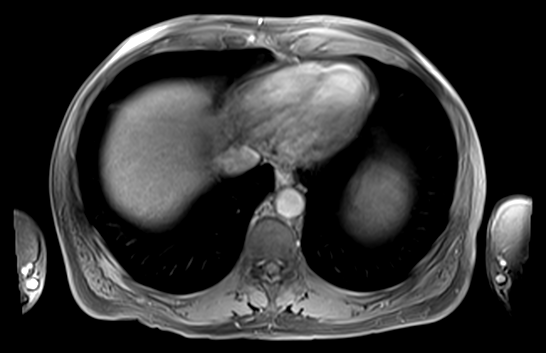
MRI of the liver, fat-suppressed T1, delayed phase, series of nine axial images through the liver, cranial to caudal.
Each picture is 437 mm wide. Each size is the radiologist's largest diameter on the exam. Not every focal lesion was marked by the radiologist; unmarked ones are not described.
(1/9)
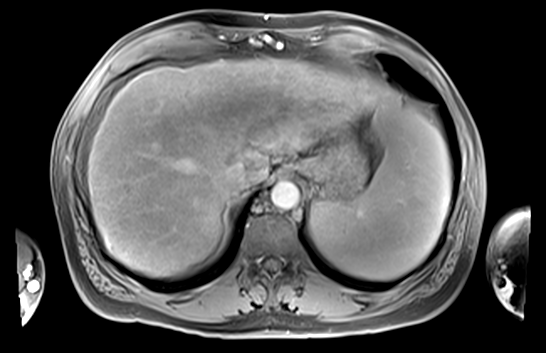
(2/9) An 18 mm nodule in segment 7 shows subtle washout in the delayed phase.
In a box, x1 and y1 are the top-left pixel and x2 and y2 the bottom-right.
The 18 mm nodule in segment 7 lies within x1=121 y1=182 x2=140 y2=197.
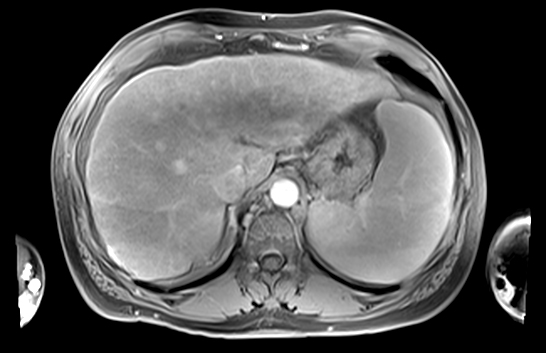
(3/9) A 13 mm segment 7 nodule has nearly the same signal as the liver in the delayed phase and has an enhancing capsule. The 13 mm nodule in segment 7 lies within x1=108 y1=237 x2=115 y2=246. The 18 mm nodule in segment 7 is seen again. The 18 mm nodule in segment 7 lies within x1=124 y1=185 x2=133 y2=196. A 12 mm segment 4 nodule shows washout in the delayed phase. The nodule in segment 4 lies within x1=176 y1=101 x2=189 y2=113.
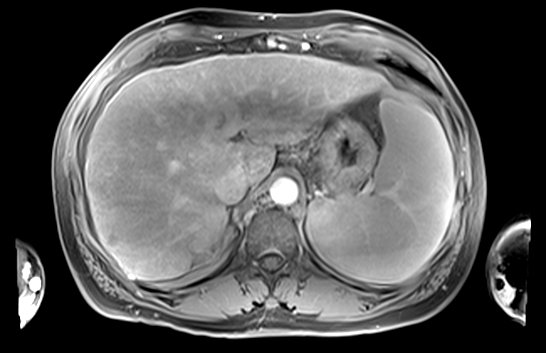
(4/9) The 13 mm nodule in segment 7 is seen again. Position of the 13 mm nodule in segment 7: x1=106 y1=235 x2=118 y2=246.
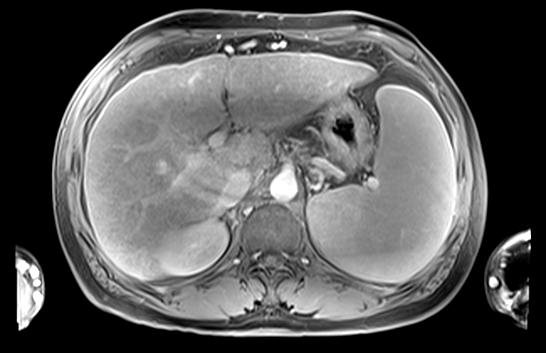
(5/9)
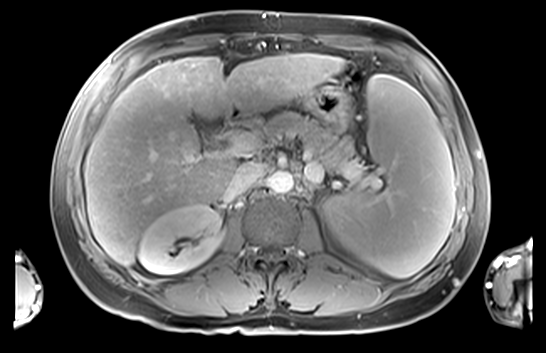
(6/9)
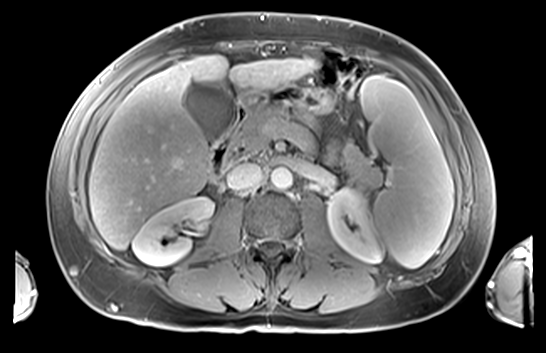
(7/9)
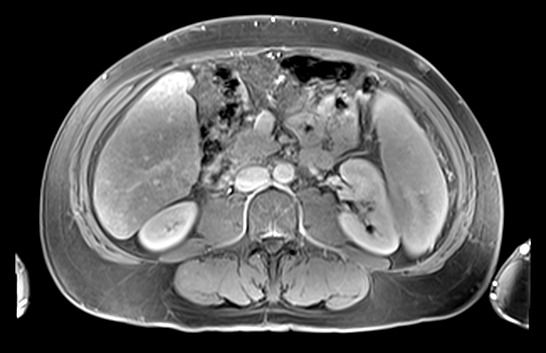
(8/9)
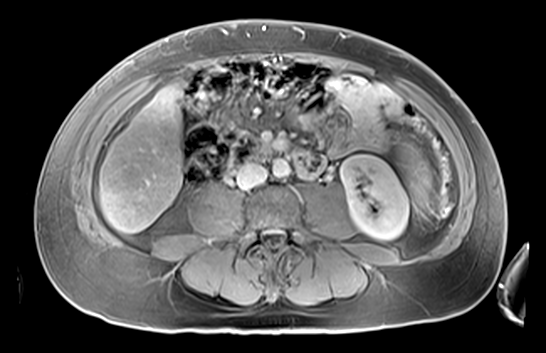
(9/9)
Summary: Marked on the whole exam (three): 12 mm segment 4 nodule, LR-5, HCC by imaging; nodule of 18 mm in segment 7, LR-5, HCC by imaging; 13 mm segment 7 nodule, LR-5, HCC by imaging. Multiple tumors, early stage by the Barcelona criteria. The liver is cirrhotic. Background liver as recorded for the exam: moderate cirrhotic distortion and a nodular contour.